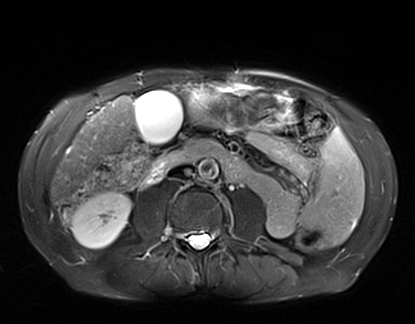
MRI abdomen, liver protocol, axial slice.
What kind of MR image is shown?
T2 with fat suppression.
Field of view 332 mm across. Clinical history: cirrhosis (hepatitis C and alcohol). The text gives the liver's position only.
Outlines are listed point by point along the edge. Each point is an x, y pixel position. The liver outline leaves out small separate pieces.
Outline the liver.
The outline of the liver runs through 123,100 131,105 131,120 129,123 128,134 126,136 126,142 111,149 100,157 90,167 76,187 64,195 59,197 57,196 57,177 63,163 74,148 77,138 100,115 107,112 112,106.